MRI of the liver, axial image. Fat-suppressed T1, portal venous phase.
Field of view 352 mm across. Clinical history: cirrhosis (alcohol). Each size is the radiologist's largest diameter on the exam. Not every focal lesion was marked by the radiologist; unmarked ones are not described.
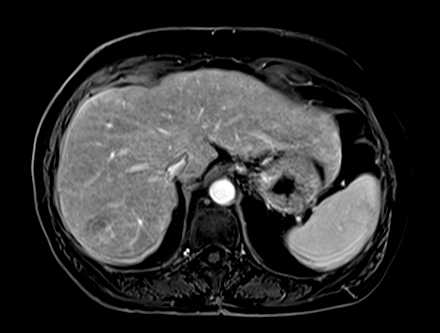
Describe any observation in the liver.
A 30 mm segment VII lesion is seen. It is darker than the liver in the portal venous phase (washout). The radiologist also recorded an enhancing capsule in the portal venous phase.
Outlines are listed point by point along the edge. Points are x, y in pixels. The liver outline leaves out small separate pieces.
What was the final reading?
Reading of the full exam: LR-5, definitely HCC. Diagnosed as hepatocellular carcinoma on imaging.
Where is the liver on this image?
Liver outline: 203,69 218,69 248,75 267,87 280,99 297,105 310,106 329,117 338,137 338,165 333,179 329,184 326,184 325,172 322,166 314,157 307,154 285,148 274,148 249,156 236,156 222,145 209,141 208,145 215,152 215,156 197,178 190,181 182,181 179,178 188,163 188,156 184,152 165,167 166,180 174,184 175,202 169,214 168,224 157,244 147,254 131,261 108,260 101,257 78,240 68,226 59,202 57,163 75,117 90,99 107,90 127,89 129,87 141,87 145,90 153,89 178,72 201,71.